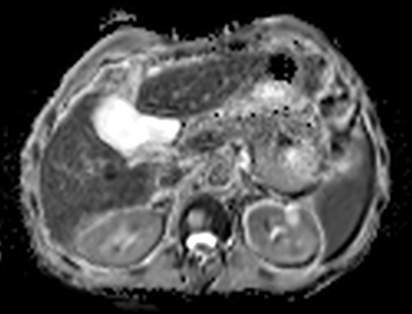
Liver MRI, transverse image.
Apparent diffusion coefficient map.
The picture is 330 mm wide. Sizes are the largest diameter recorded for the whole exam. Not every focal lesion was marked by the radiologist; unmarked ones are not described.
{"findings": "15 mm observation in segment 5. It has a lower ADC than the liver.",
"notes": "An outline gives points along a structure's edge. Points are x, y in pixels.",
"position": "Outline of the observation: 108,166 114,166 118,170 118,178 115,181 107,181 103,174 103,171.", "impression": "With all sequences, the radiologist's category is LR-4, probably HCC. Tissue diagnosis: moderately differentiated HCC."}